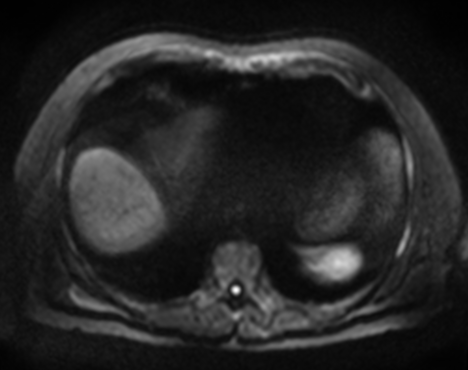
Hepatic MRI, diffusion-weighted, high b-value (b = 600 s/mm²), series of seven axial images through the liver, cranial to caudal.
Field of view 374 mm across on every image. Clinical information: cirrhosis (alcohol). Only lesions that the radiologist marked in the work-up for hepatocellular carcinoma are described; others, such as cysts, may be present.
Image 1 of 7
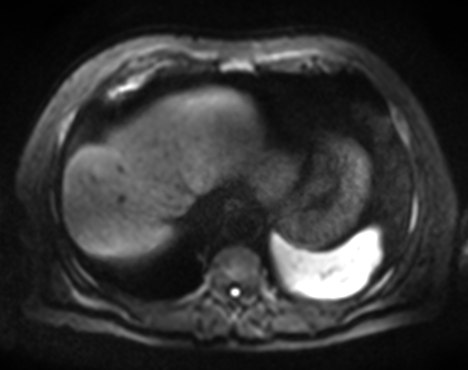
Image 2 of 7
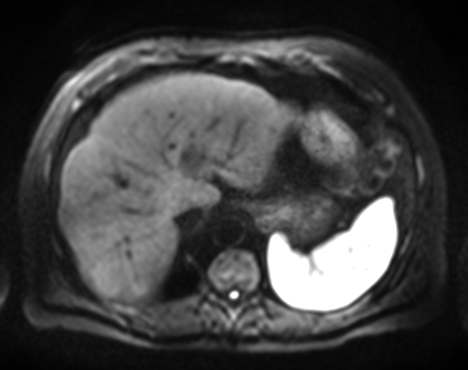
Image 3 of 7
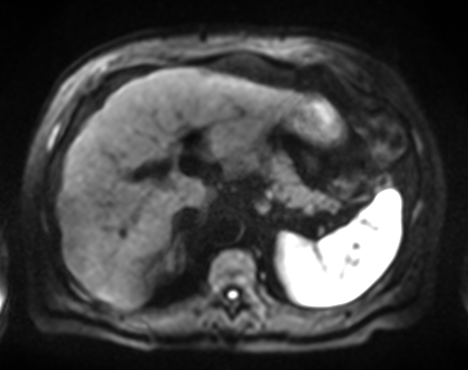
Image 4 of 7
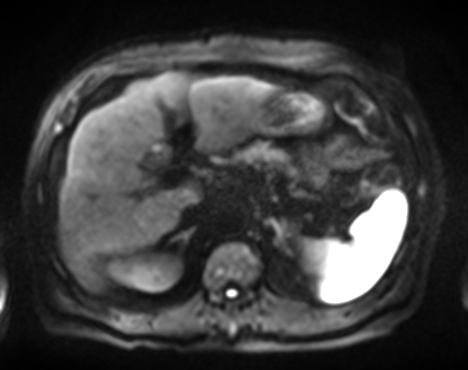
Image 5 of 7: A 1.6 cm segment 3 observation is mildly hyperintense on high b-value diffusion.
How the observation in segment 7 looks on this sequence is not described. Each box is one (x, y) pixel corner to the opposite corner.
Bounding box of the observation in segment 3: (198, 113) to (216, 129).
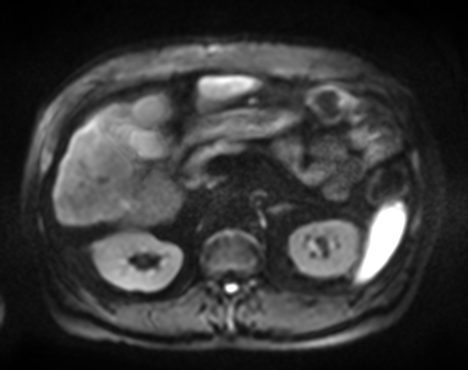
Image 6 of 7
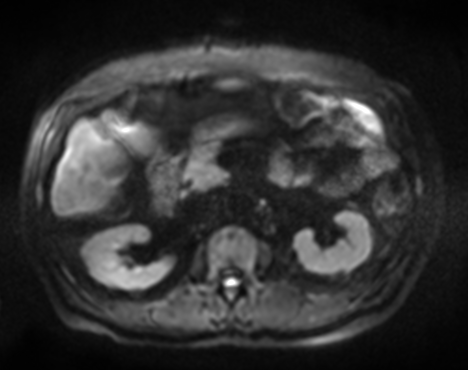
Image 7 of 7
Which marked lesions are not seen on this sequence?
The 1.2 cm segment 8 observation is not visible on high b-value diffusion. The 1.0 cm observation in segment 6 cannot be told from the liver on high b-value diffusion.
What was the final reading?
Marked on the whole exam (four): observation of 1.6 cm in segment 3, LR-4, biopsy-proven HCC; 1.0 cm observation in segment 6, LR-2, hemangioma; 1.2 cm segment 8 observation, LR-2, hemangioma; observation of 1.5 cm in segment 7, LR-2, hemangioma. Single tumor, very early stage by the Barcelona criteria. Background liver as recorded for the exam: moderate cirrhotic distortion.